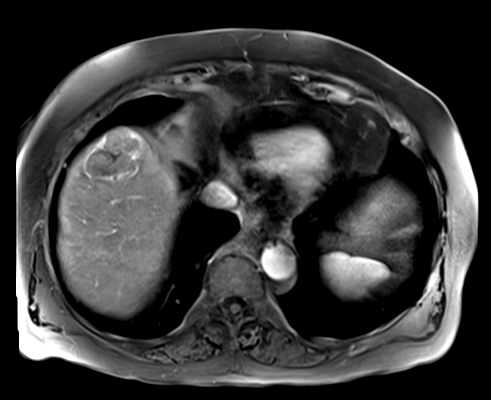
Hepatic MRI, axial image.
Portal venous phase T1 with fat suppression.
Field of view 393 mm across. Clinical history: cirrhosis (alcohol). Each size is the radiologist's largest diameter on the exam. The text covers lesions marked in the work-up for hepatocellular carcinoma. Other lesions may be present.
There is a lesion of 57 mm in segment VIII. It shows washout in the portal venous phase and has an enhancing capsule.
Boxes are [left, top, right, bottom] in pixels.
Bounding box of the lesion: [84, 127, 141, 180]. On the whole exam it was read as LI-RADS LR-5. Diagnosed as hepatocellular carcinoma on imaging.